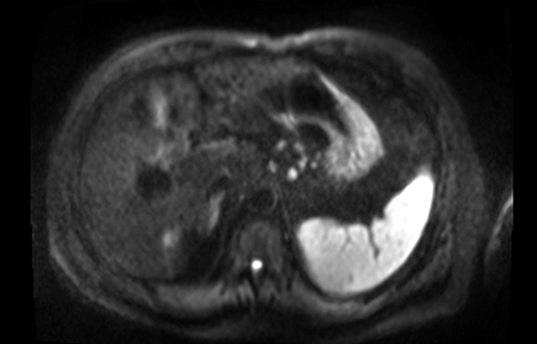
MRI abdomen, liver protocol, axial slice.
Diffusion-weighted, high b-value (b = 600).
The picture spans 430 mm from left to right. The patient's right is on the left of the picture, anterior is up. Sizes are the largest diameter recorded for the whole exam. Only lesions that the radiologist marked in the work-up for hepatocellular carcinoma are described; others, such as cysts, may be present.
Findings: There is a lesion of 34 mm in segment 5. It can be seen on high b-value diffusion.
Conclusion: With all sequences, the radiologist's category is LR-5, definitely HCC. Tissue diagnosis: well differentiated HCC.